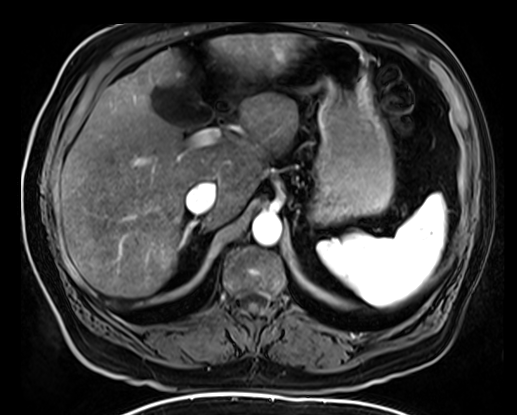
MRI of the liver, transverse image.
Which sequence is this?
T1 fat-sat after contrast, arterial phase.
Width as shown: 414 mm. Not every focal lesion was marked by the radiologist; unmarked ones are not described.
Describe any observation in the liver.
Lesion of 12 mm in segment III. It enhances more than the liver in the arterial phase.
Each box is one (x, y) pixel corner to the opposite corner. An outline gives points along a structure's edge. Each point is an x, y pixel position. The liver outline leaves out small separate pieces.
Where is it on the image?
The outline of the lesion runs through 278,51 281,51 283,54 282,60 279,60 276,55 276,52.
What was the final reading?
With all sequences, the radiologist's category is LI-RADS category LR-5 (definitely HCC). Diagnosed as hepatocellular carcinoma on imaging.
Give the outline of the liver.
The liver lies within (63, 51) to (295, 292). A separate part of the liver in this plane: (209, 35) to (310, 76).